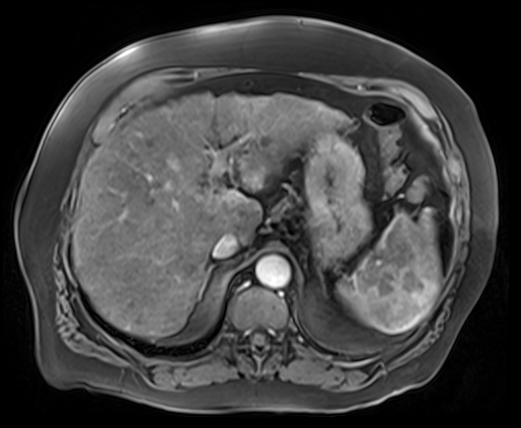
Hepatic MRI, transverse image.
T1 fat-sat after contrast, arterial phase.
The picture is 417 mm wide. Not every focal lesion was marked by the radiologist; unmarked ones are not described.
FINDINGS: 15 mm segment IV observation. It shows arterial phase hyperenhancement.
Impression: With all sequences, the radiologist's category is LI-RADS LR-4. The radiologist's working diagnosis was a dysplastic nodule.